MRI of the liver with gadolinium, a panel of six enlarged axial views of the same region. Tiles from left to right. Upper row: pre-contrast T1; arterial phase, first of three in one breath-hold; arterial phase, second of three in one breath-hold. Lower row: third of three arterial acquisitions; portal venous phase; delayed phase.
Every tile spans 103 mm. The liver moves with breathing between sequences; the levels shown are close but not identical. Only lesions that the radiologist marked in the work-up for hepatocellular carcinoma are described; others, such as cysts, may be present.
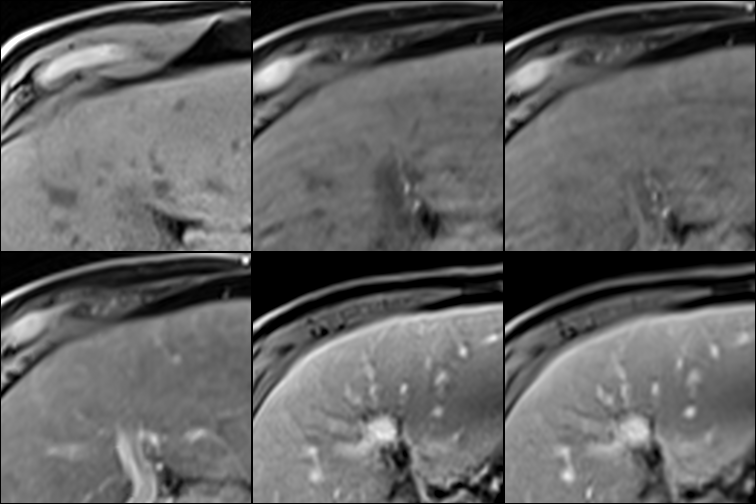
This patient had no HCC. The liver is cirrhotic.